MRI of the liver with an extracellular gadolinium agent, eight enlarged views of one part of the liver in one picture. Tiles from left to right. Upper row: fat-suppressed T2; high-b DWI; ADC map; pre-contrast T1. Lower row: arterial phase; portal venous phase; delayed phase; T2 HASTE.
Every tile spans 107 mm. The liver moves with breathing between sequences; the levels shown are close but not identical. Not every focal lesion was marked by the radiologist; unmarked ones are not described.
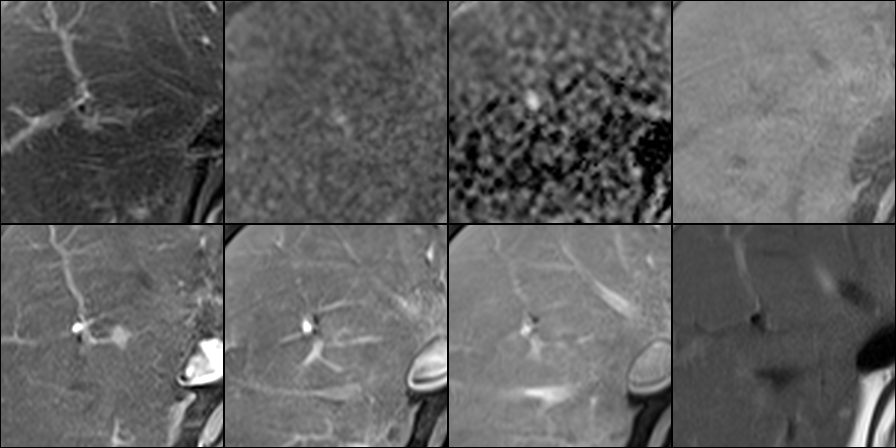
A 13 mm segment 8 lesion is seen. It is slightly brighter than the liver on T2. It has nearly the same signal as the liver on pre-contrast T1. It is hyperenhancing in the arterial phase. It is about isointense to the liver in the portal venous phase and has an enhancing capsule. It is darker than the liver in the delayed phase (washout). It has no correlate on high b-value diffusion or on the ADC map. No restricted diffusion is seen.
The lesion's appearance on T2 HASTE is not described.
Also recorded: fat in the lesion. LR-5, definitely HCC. HCC by imaging criteria. Another marked finding is a 12 mm lesion in segment 6 (LR-5, HCC by imaging).